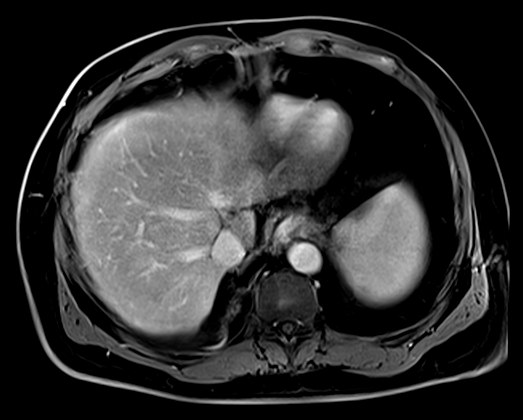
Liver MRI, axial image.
Fat-suppressed T1, portal venous phase.
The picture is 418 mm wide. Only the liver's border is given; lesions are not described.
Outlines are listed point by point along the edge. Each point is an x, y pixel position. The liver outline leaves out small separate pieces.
Liver outline: 179,109 222,109 230,112 240,134 248,172 259,188 260,198 252,203 241,204 231,213 233,216 241,213 251,214 251,231 248,236 246,237 237,231 226,221 222,222 209,238 206,246 209,261 217,271 222,271 219,274 219,279 206,313 191,328 155,328 132,320 117,311 98,289 88,259 85,255 84,244 82,242 82,231 76,204 76,180 77,172 85,156 93,146 113,128 143,114 159,114 161,112 177,111.